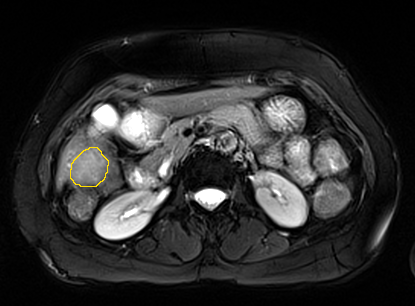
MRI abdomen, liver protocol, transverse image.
T2 with fat suppression.
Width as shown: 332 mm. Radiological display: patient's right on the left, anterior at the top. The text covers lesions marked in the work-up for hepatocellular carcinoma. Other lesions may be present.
Description: There is a 4.7 cm segment 5 lesion. It is mildly hyperintense on T2. It is cut away from its widest part here.
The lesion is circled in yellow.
Impression: Reading of the full exam: LR-5, definitely HCC. Tissue diagnosis: well differentiated HCC.